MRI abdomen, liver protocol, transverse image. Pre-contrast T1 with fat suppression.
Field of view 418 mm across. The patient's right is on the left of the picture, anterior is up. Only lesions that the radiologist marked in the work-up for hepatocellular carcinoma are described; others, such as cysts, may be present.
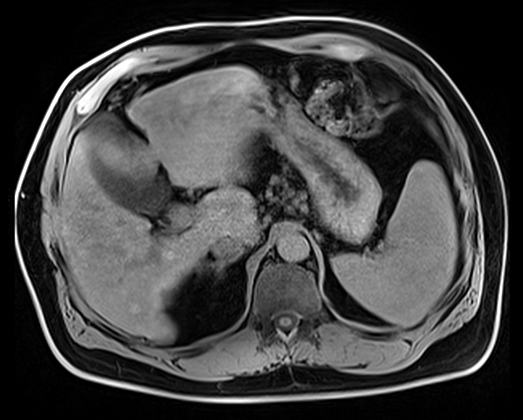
This image shows a 32 mm segment IV mass. It is about isointense to the liver on pre-contrast T1.
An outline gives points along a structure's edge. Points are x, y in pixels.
The outline of the mass runs through (105, 144) (112, 144) (116, 146) (123, 154) (126, 161) (126, 172) (124, 174) (111, 169) (101, 159) (101, 150). Reading of the full exam: LI-RADS category LR-5 (definitely HCC). HCC by imaging criteria.